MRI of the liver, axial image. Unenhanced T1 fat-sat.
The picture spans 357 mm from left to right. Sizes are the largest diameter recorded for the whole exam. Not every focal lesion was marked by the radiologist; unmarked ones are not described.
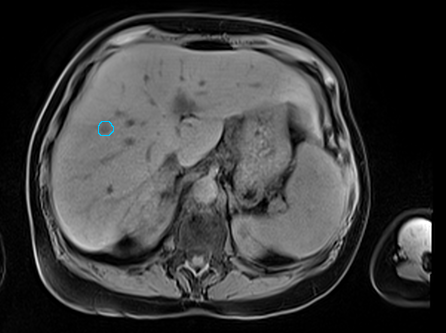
FINDINGS: A 12 mm segment 8 lesion is seen. It is hypointense on pre-contrast T1.
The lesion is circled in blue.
Conclusion: On the whole exam it was read as LI-RADS category LR-4 (probably HCC). Biopsy: moderately differentiated hepatocellular carcinoma.